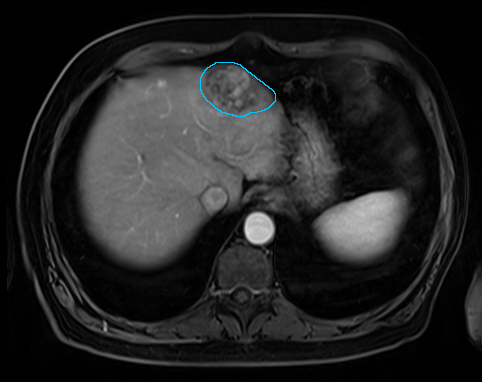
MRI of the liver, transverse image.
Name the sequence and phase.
T1 fat-sat after contrast, arterial phase.
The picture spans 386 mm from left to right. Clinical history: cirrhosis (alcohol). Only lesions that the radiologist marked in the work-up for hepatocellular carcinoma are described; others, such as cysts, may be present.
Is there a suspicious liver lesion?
This image shows an observation of 62 mm in segments 2 and 3. It is darker than the liver in the arterial phase. The radiologist also recorded arterial phase hyperenhancement, which is hard to see on this image.
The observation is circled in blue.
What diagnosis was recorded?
Reading of the full exam: LR-5, definitely HCC. HCC by imaging criteria.